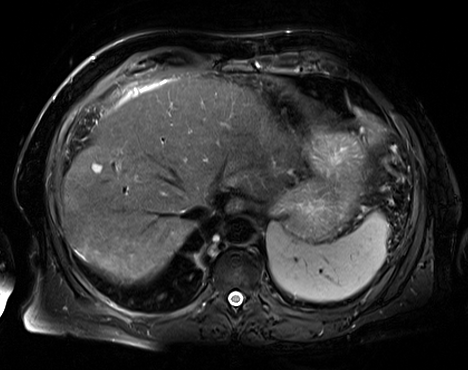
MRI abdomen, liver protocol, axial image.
T2 with fat suppression.
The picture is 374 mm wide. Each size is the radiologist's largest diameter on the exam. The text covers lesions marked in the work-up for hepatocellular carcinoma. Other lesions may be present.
{"findings": "There is a 12 mm nodule in segment VIII. It has high signal on T2.",
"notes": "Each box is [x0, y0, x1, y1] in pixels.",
"position": "Bounding box of the nodule: [91, 162, 101, 173].", "impression": "On the whole exam it was read as LI-RADS category LR-2 (probably benign). Final label: hemangioma."}